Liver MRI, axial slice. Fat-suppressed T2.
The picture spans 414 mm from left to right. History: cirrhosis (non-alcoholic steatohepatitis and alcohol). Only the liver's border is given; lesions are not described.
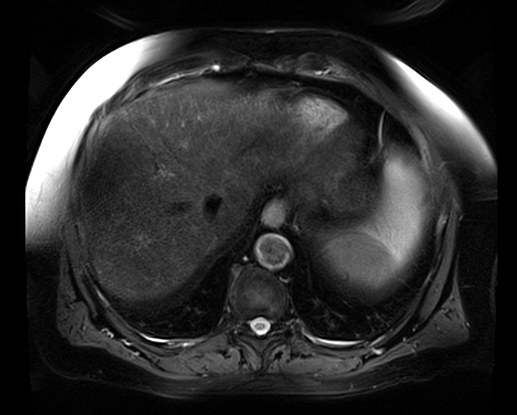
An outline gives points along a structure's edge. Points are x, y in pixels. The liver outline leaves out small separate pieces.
The outline of the liver runs through 194,84 216,84 223,85 225,87 237,88 267,101 270,104 277,105 288,110 292,119 303,125 319,129 342,129 345,131 352,131 353,141 343,157 335,165 329,168 307,168 301,165 278,165 265,171 254,182 236,217 219,232 219,234 178,279 158,290 129,295 123,293 117,287 109,285 103,279 100,270 95,263 94,246 92,244 91,237 91,190 95,168 103,154 108,138 115,130 120,120 131,108 141,104 153,94 166,93 168,91 178,90.